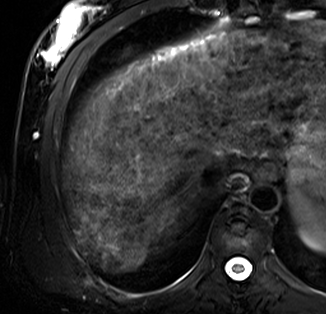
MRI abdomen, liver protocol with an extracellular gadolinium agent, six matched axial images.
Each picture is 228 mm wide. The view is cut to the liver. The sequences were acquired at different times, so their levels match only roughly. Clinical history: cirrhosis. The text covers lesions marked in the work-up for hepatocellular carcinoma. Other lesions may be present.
1. Fat-suppressed T2.
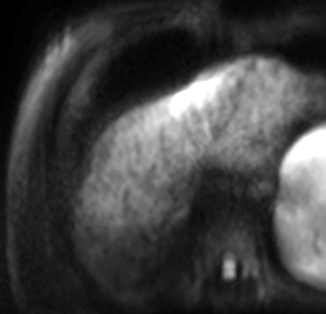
2. DWI at high b-value (b = 800 s/mm²).
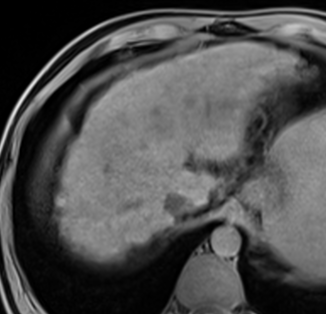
3. Pre-contrast T1 with fat suppression.
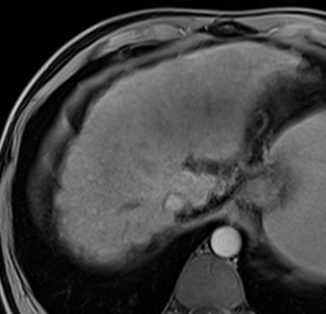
4. Arterial phase T1 with fat suppression.
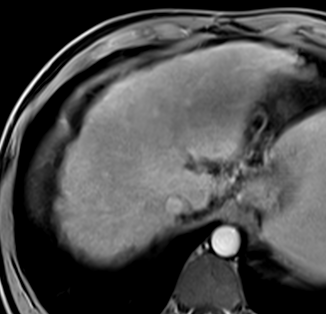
5. Fat-suppressed T1, portal venous phase.
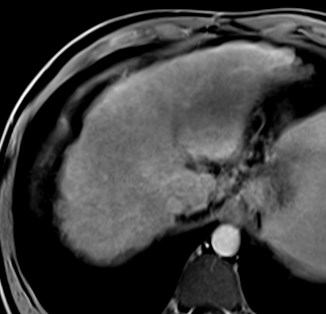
6. Fat-suppressed T1, delayed phase.
Summary: No hepatocellular carcinoma was diagnosed in this patient.